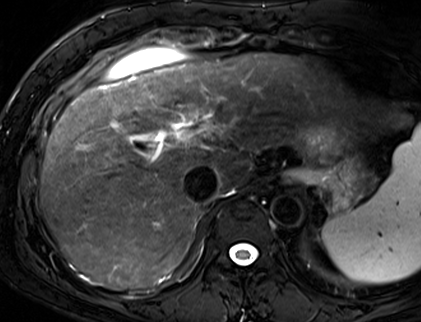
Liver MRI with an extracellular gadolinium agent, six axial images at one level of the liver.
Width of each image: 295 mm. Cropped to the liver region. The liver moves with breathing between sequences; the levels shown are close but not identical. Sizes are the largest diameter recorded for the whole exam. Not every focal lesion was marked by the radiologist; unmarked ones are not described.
Image 1: Fat-suppressed T2. A lesion of 9 mm in segment 8 is mildly hyperintense on T2.
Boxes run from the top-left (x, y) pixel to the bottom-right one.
Position of the lesion in segment 8: (112, 105) to (121, 116).
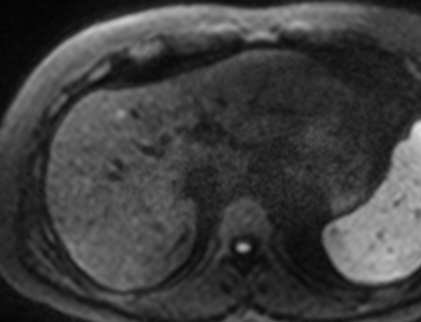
Image 2: DWI at high b-value, b800. The lesion in segment 8 is brighter than the liver on high b-value diffusion. Position of the lesion in segment 8: (115, 109) to (125, 118).
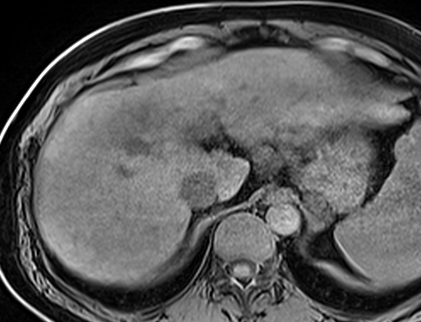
Image 3: Fat-suppressed T1 before contrast. The lesion in segment 8 cannot be told from the liver on pre-contrast T1.
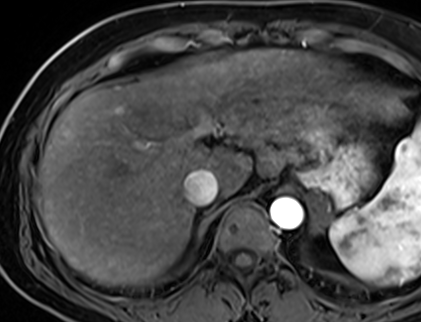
Image 4: Fat-suppressed T1, arterial phase. The lesion in segment 8 shows arterial phase hyperenhancement. Position of the lesion in segment 8: (115, 106) to (124, 114).
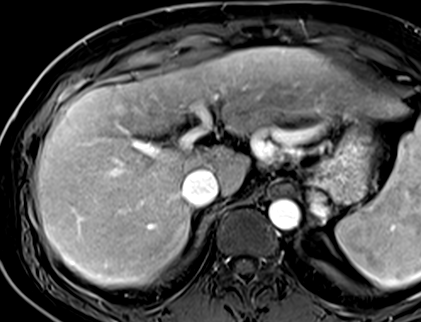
Image 5: T1 fat-sat after contrast, portal venous phase. The lesion in segment 8 does not wash out in the portal venous phase and shows no capsule. The lesion in segment 8 lies within (116, 105) to (125, 114).
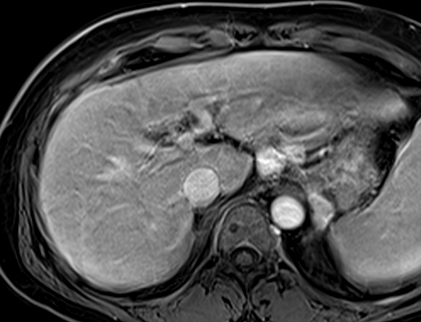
Image 6: Delayed phase T1 with fat suppression. The lesion in segment 8 has no correlate in the delayed phase.
{"impression": "Lesion of 9 mm in segment 8. LI-RADS category LR-4 (probably HCC). The major features alone give LR-3; ancillary features allow a step up to LR-4. The radiologist's working diagnosis was a dysplastic nodule. Also in view: a 37 mm lesion in segment 2 (LR-5, HCC by imaging)."}